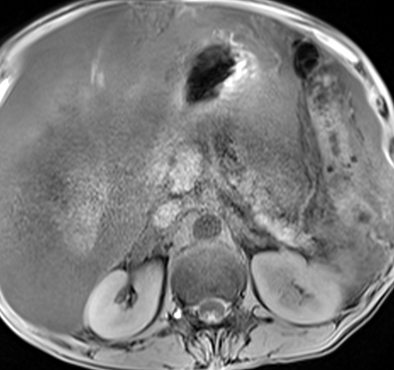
Liver MRI with extracellular contrast, nine matched axial images.
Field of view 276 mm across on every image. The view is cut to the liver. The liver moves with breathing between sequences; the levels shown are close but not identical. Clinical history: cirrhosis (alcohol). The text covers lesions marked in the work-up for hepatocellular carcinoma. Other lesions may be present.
Image 1 of 9: Fat-suppressed T1 before contrast.
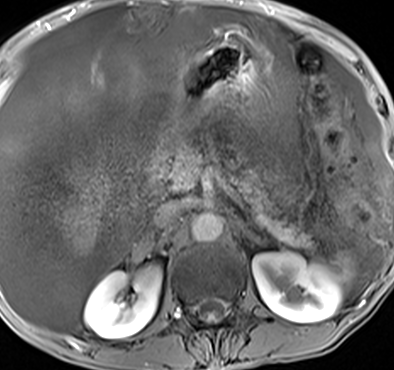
Image 2 of 9: Fat-suppressed T1, arterial phase.
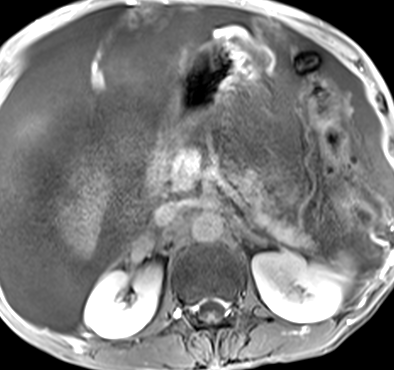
Image 3 of 9: T1 fat-sat after contrast, portal venous phase.
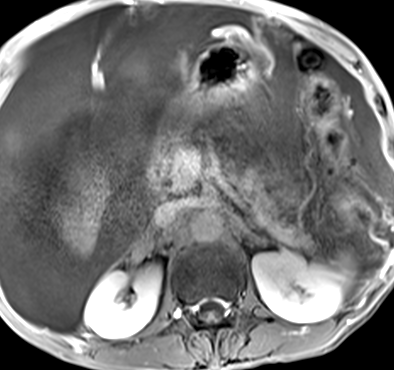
Image 4 of 9: Fat-suppressed T1, delayed phase.
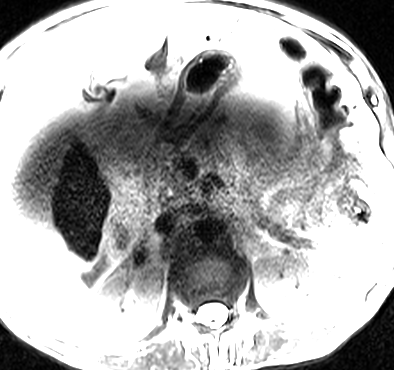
Image 5 of 9: T2 HASTE.
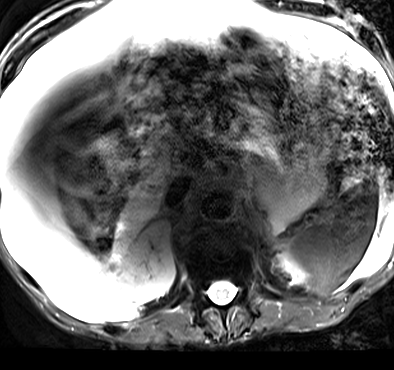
Image 6 of 9: T2 fat-sat.
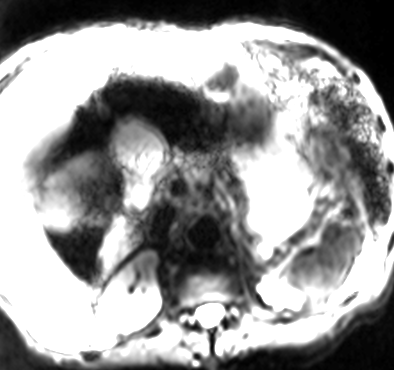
Image 7 of 9: Diffusion-weighted, low b-value (b = 50).
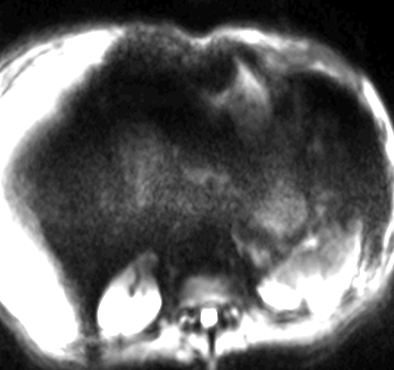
Image 8 of 9: DWI at high b-value, b600.
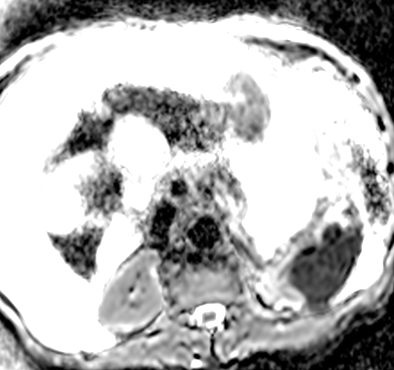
Image 9 of 9: Apparent diffusion coefficient map.
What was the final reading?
No hepatocellular carcinoma was diagnosed in this patient.